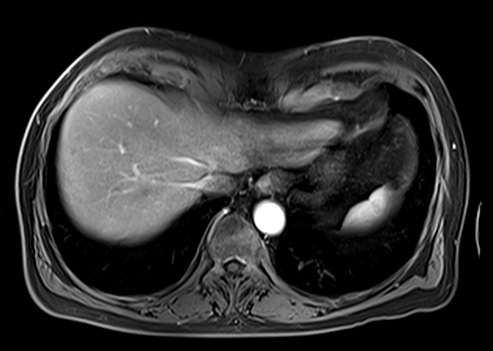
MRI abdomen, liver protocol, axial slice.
T1 fat-sat after contrast, portal venous phase.
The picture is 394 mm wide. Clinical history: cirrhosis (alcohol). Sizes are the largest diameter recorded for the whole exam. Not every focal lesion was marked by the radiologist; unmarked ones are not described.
{"findings": "A 30 mm segment VII mass is seen. It is partly darker than the liver in the portal venous phase (subtle washout). It is cut away from its widest part here. An enhancing capsule in the portal venous phase was recorded for this lesion.", "impression": "On the whole exam it was read as LR-5 (definitely HCC). Biopsy: poorly differentiated hepatocellular carcinoma."}